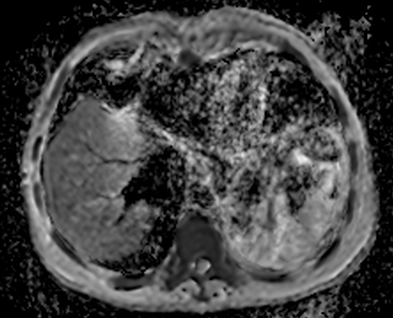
MRI of the liver, ADC map, series of seven axial images through the liver, cranial to caudal.
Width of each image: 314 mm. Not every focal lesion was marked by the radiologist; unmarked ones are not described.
1.
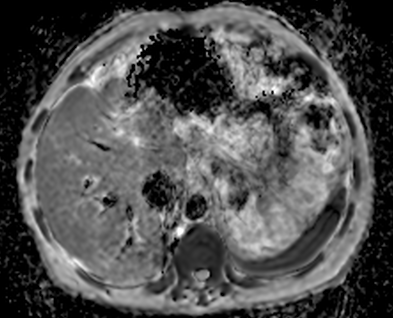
2.
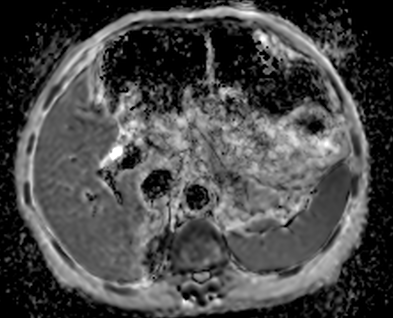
3.
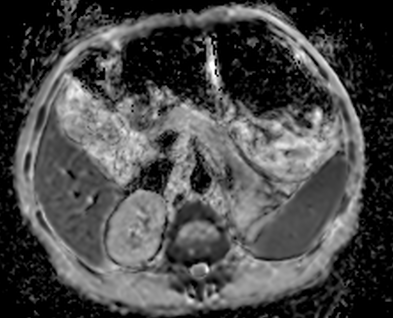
4.
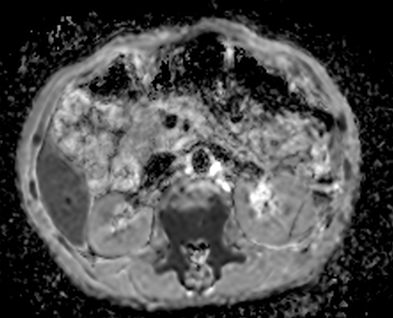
5.
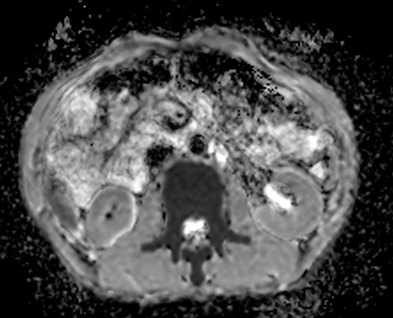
6.
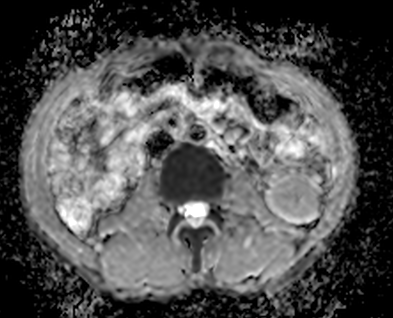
7.
- Impression: This patient had no HCC. No cirrhosis was recorded.